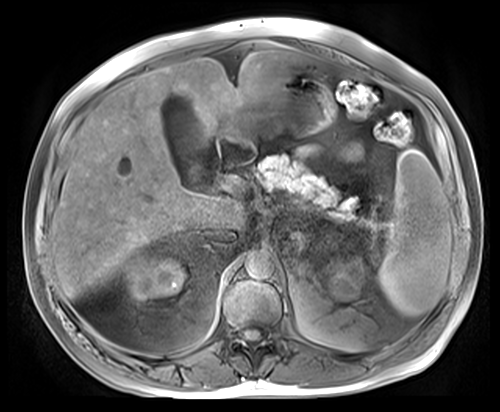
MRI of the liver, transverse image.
Unenhanced T1 fat-sat.
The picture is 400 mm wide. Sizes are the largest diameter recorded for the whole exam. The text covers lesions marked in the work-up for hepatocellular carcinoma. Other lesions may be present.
This image shows a mass of 4.2 cm in segment III. It is visible on pre-contrast T1. This slice passes off its center. Reading of the full exam: LR-5, definitely HCC. HCC by imaging criteria.